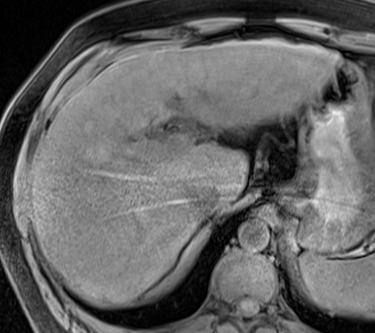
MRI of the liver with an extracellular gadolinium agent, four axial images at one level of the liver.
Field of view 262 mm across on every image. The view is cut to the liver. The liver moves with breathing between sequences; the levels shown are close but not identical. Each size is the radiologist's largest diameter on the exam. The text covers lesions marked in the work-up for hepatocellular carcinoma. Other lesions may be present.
Image 1 of 4: Fat-suppressed T1 before contrast. A nodule in segment 5 is about isointense to the liver on pre-contrast T1.
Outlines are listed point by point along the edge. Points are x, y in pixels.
The outline of the nodule in segment 5 runs through (81, 123) (89, 125) (90, 137) (83, 137) (78, 133) (78, 127).
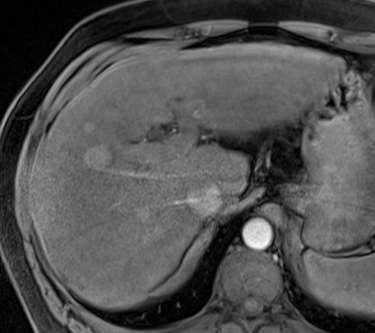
Image 2 of 4: T1 fat-sat after contrast, arterial phase. The nodule in segment 5 enhances slightly more than the liver in the arterial phase. The outline of the nodule in segment 5 runs through (87, 119) (95, 121) (96, 133) (85, 131) (84, 122).
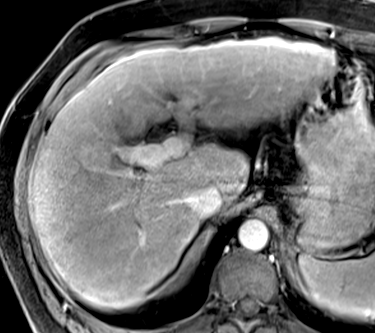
Image 3 of 4: Portal venous phase T1 with fat suppression. The nodule in segment 5 is not visible in the portal venous phase.
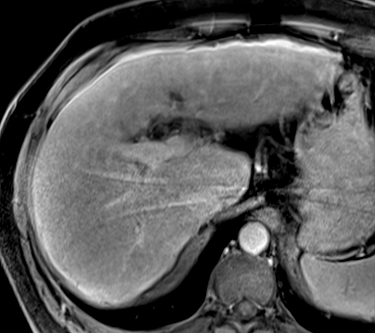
Image 4 of 4: T1 fat-sat after contrast, delayed phase. The nodule in segment 5 has no correlate in the delayed phase.
Conclusion: Segment 5 nodule. LI-RADS LR-3. The radiologist's working diagnosis was a dysplastic nodule. Also in view: a nodule in segment 8 (LR-5, HCC by imaging). A further 11 mm nodule in segment 6 is also in view (LR-3, presumed dysplastic nodule).